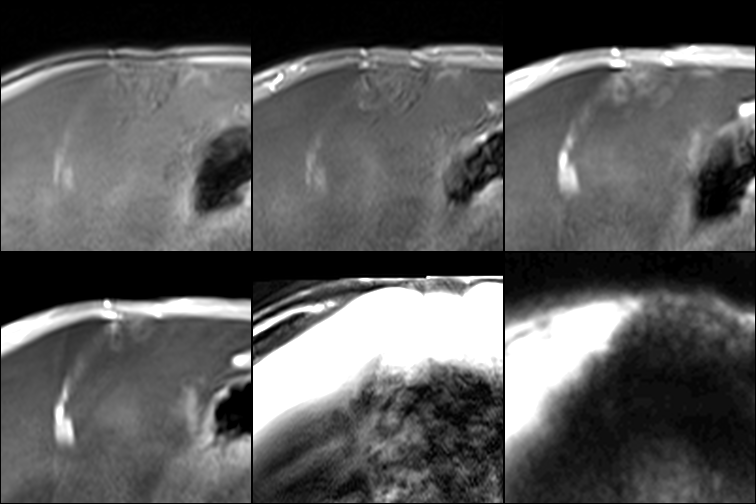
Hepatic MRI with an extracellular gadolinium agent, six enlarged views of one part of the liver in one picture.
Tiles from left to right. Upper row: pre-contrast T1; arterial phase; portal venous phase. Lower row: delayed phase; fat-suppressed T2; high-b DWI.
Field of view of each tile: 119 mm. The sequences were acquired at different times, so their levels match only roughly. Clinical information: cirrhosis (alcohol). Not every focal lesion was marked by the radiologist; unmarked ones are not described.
Conclusion: No HCC was found on this exam.